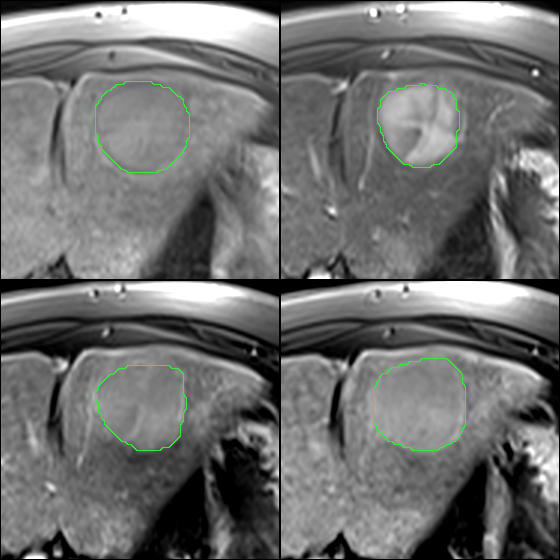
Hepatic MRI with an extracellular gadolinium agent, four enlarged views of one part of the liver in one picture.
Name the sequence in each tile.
Top row, left to right: pre-contrast T1; arterial phase. Bottom row: portal venous phase; delayed phase.
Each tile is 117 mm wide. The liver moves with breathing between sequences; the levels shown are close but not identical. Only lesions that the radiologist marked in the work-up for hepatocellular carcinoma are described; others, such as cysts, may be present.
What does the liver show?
A 42 mm segment 3 lesion is seen. It is about isointense to the liver on pre-contrast T1. It is hyperenhancing in the arterial phase. It is brighter than the liver in the portal venous phase. It is brighter than the liver in the delayed phase. An enhancing capsule was recorded for this lesion. Washout was recorded for this lesion but is not obvious on these views.
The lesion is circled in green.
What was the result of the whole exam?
42 mm segment 3 lesion. LI-RADS LR-5. Diagnosed as hepatocellular carcinoma on imaging.